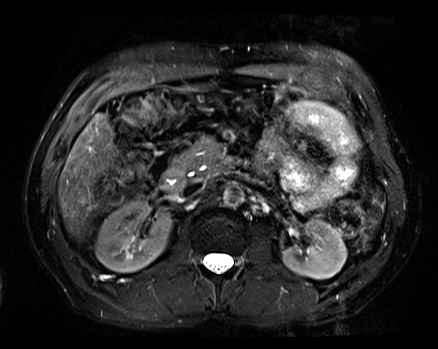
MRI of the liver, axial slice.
T2 with fat suppression.
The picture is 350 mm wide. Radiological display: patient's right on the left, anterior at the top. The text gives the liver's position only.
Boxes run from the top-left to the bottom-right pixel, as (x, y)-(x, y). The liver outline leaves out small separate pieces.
Bounding box of the liver: (61, 115)-(113, 232).